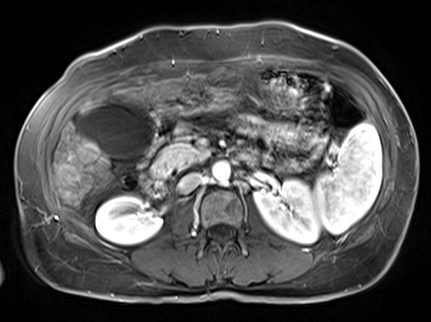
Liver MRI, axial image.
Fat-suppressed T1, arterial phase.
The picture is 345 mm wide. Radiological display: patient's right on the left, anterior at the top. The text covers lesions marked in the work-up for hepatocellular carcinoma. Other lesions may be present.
Description: Observation of 21 mm in segment VI. It is brighter than the liver in the arterial phase. This image shows an observation of 18 mm in segment VI. It is hyperintense in the arterial phase.
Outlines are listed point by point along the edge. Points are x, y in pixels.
Outline of the 21 mm observation in segment VI: 64,165 74,167 78,173 78,180 72,185 63,185 59,181 59,169. Outline of the 18 mm observation in segment VI: 89,143 96,146 99,150 99,155 93,162 83,161 80,156 80,150 82,147.